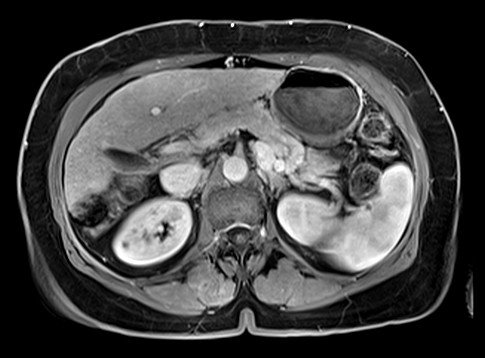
Liver MRI, axial slice.
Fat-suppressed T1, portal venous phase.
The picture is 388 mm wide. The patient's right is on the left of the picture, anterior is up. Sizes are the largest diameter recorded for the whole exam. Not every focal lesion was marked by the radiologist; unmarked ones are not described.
This image shows a 3.0 cm mass in segment V. It shows no washout in the portal venous phase. It is cut away from its widest part here. With all sequences, the radiologist's category is LR-5 (definitely HCC). Tissue diagnosis: well differentiated HCC.